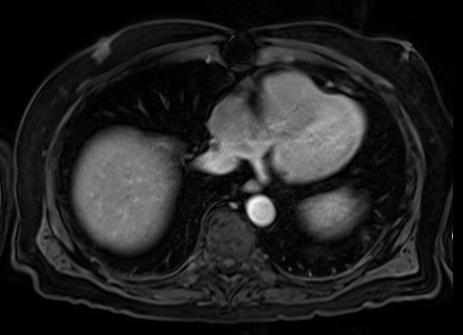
Liver MRI, arterial phase T1 with fat suppression, series of seven axial images through the liver, cranial to caudal.
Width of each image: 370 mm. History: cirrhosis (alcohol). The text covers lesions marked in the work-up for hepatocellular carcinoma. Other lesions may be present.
1.
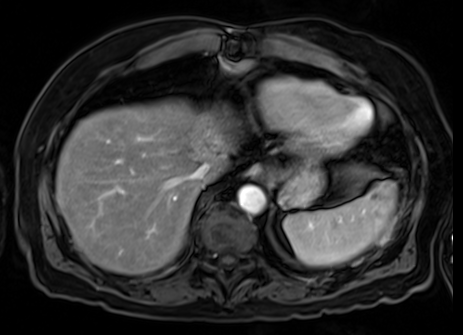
2.
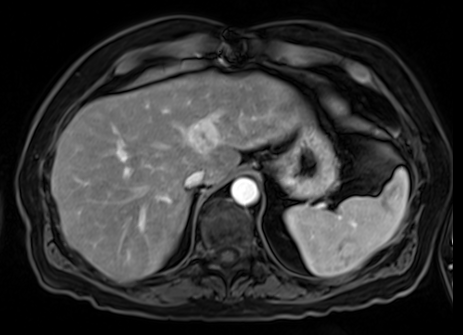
3. A lesion in segments II and IV shows arterial phase hyperenhancement.
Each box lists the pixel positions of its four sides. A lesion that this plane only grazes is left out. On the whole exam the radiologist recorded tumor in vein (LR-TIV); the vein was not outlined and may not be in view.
The lesion lies within left=180, top=116, right=227, bottom=160.
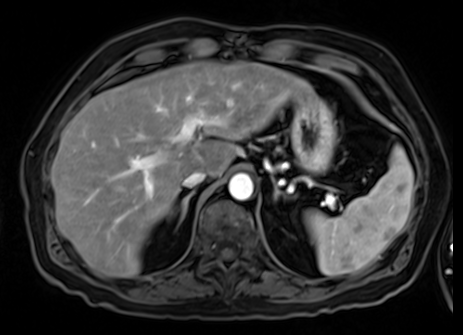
4.
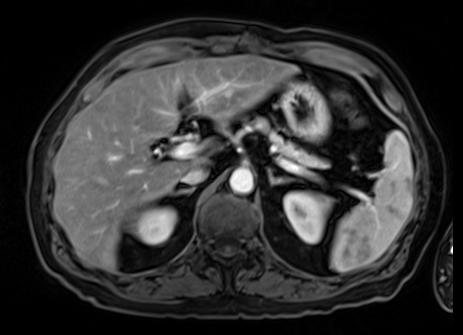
5.
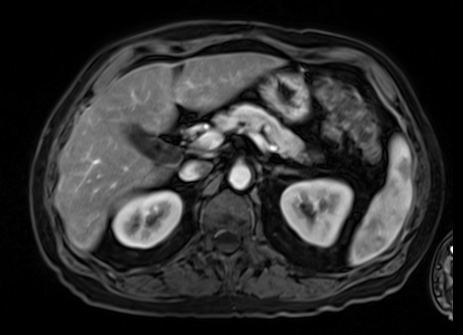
6.
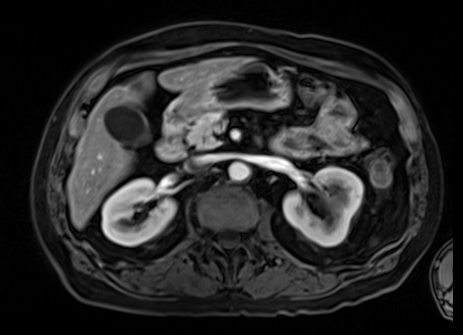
7.
{"impression": "One lesion marked on this exam: lesion in segments II and IV, biopsy-proven HCC. Recorded pattern: single tumor; Barcelona criteria: early stage. Background liver as recorded for the exam: mild cirrhotic distortion."}